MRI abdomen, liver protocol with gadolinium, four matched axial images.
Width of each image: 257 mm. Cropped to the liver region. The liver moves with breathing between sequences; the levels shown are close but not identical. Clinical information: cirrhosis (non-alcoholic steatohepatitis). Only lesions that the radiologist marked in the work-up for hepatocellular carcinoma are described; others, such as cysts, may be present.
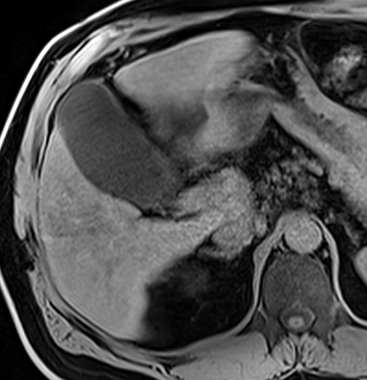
1. Pre-contrast T1 with fat suppression. A 21 mm nodule in segment 6 is about isointense to the liver on pre-contrast T1.
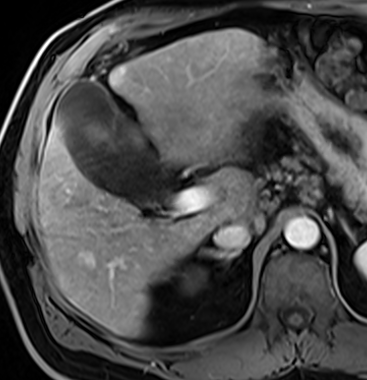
2. T1 fat-sat after contrast, arterial phase. The nodule is hyperenhancing in the arterial phase.
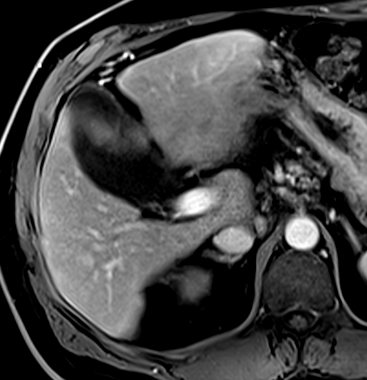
3. Portal venous phase T1 with fat suppression. The nodule shows no washout in the portal venous phase and has no enhancing capsule.
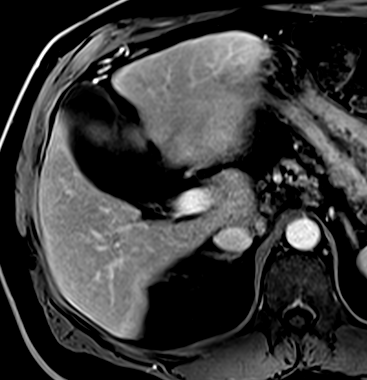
4. Delayed phase T1 with fat suppression. The nodule has no correlate in the delayed phase.
Conclusion: 21 mm nodule in segment 6. Major features: arterial phase hyperenhancement. LI-RADS category LR-3 (intermediate probability of malignancy). The major features alone would give LR-4; the radiologist chose one step lower. Recorded as a presumed dysplastic nodule; not diagnosed as HCC.